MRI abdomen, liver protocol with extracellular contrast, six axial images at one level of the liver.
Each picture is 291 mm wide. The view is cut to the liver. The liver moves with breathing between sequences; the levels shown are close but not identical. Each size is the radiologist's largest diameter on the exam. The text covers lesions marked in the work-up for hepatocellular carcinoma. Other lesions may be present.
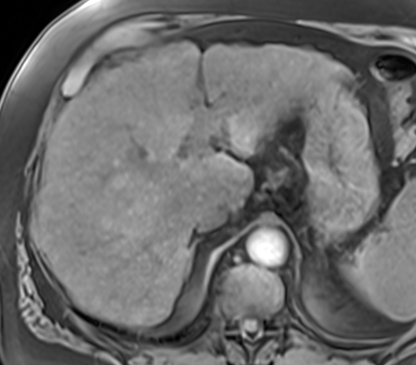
Image 1 of 6: Pre-contrast T1 with fat suppression. The nodule of 15 mm in segment 4 is not visible on pre-contrast T1.
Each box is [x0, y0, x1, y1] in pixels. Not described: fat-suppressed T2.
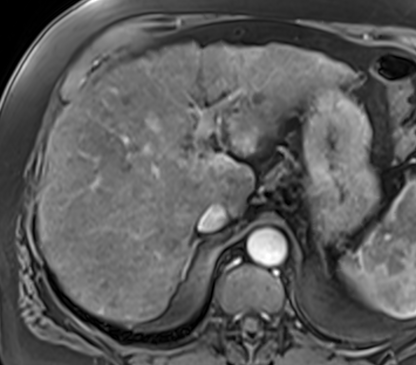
Image 2 of 6: Arterial phase T1 with fat suppression. The nodule in segment 4 shows arterial phase hyperenhancement. Position of the nodule in segment 4: [145, 111, 157, 129].
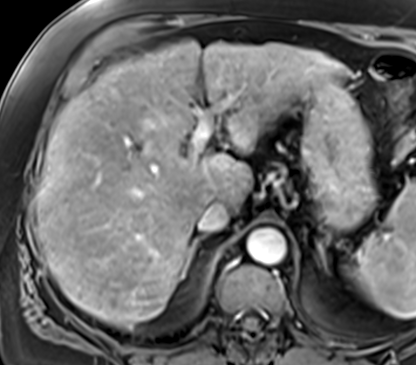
Image 3 of 6: Fat-suppressed T1, portal venous phase. The nodule in segment 4 remains hyperintense to the liver in the portal venous phase without washout and shows no capsule. Position of the nodule in segment 4: [144, 119, 154, 130].
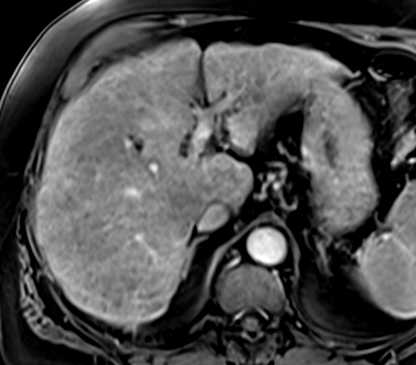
Image 4 of 6: Fat-suppressed T1, delayed phase. The nodule in segment 4 is brighter than the liver in the delayed phase. The nodule in segment 4 lies within [142, 119, 153, 129].
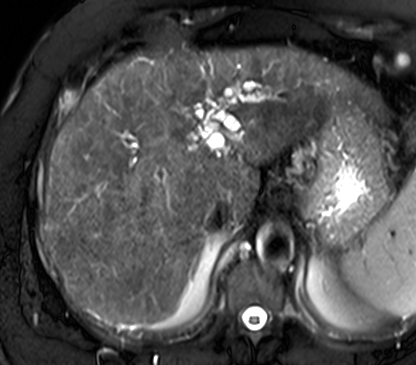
Image 5 of 6: T2 with fat suppression.
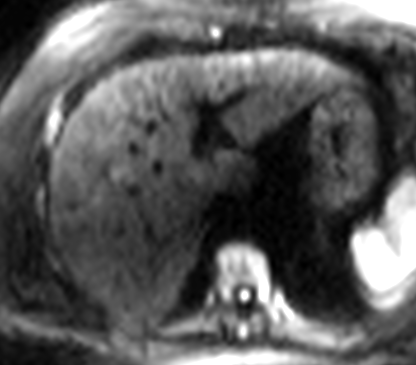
Image 6 of 6: Diffusion-weighted, high b-value, b800. The nodule in segment 4 has no correlate on high b-value diffusion.
Reading: Washout in the delayed phase was recorded for this lesion but is not obvious on these images. These views pass off its widest part.
Conclusion: 15 mm segment 4 nodule. Major features: arterial phase hyperenhancement and washout. LI-RADS LR-4. The major features alone would give LR-5; the radiologist chose one step lower. Recorded as a presumed dysplastic nodule; not diagnosed as HCC. Another marked finding is a 14 mm segment 5 nodule (LR-5, HCC by imaging).